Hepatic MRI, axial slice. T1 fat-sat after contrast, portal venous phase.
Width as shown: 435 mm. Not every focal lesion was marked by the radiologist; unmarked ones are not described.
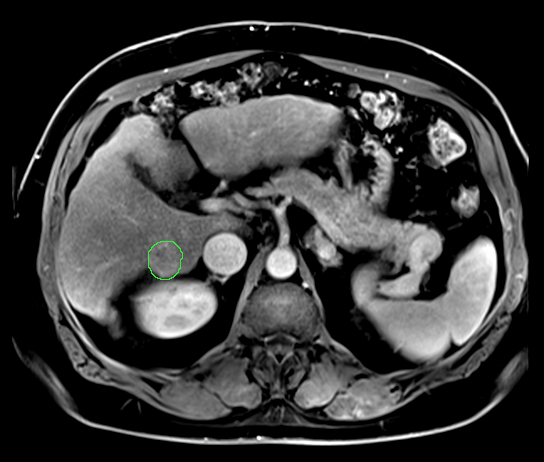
A 32 mm mass in segment 6 is seen. It does not wash out in the portal venous phase and has a non-enhancing capsule.
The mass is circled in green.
On the whole exam it was read as LR-5, definitely HCC. Diagnosed as hepatocellular carcinoma on imaging.